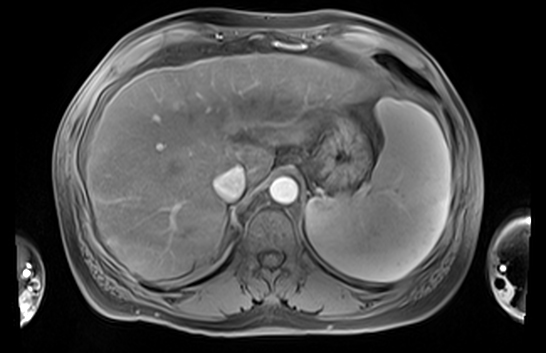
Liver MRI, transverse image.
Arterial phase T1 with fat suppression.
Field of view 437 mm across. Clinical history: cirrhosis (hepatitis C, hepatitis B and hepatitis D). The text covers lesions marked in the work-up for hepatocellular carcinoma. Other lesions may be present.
13 mm segment 7 lesion. It shows arterial phase hyperenhancement. Lesion of 12 mm in segment 4. It is brighter than the liver in the arterial phase. Whole exam. The lesion in segment 7: LR-5, HCC by imaging. The lesion in segment 4: LR-5, HCC by imaging.